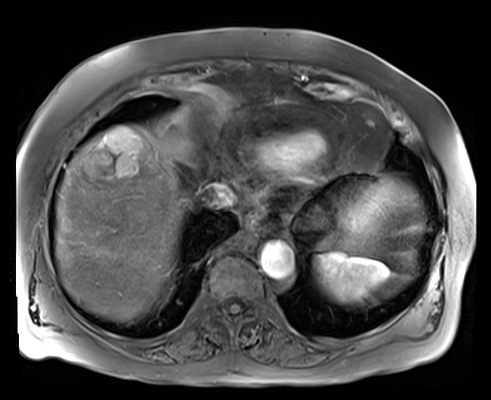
MRI of the liver, axial slice.
Arterial phase T1 with fat suppression.
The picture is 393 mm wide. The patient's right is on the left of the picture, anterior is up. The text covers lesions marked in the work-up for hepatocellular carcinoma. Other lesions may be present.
{"findings": "A 5.7 cm lesion in segment 8 is seen. It enhances more than the liver in the arterial phase.",
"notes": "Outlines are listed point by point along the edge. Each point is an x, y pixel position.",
"position": "Outline of the lesion: 123,126 129,127 143,141 144,149 138,162 138,172 134,175 122,175 118,178 91,180 83,168 85,158 110,130.", "impression": "On the whole exam it was read as LI-RADS LR-5. Diagnosed as hepatocellular carcinoma on imaging."}